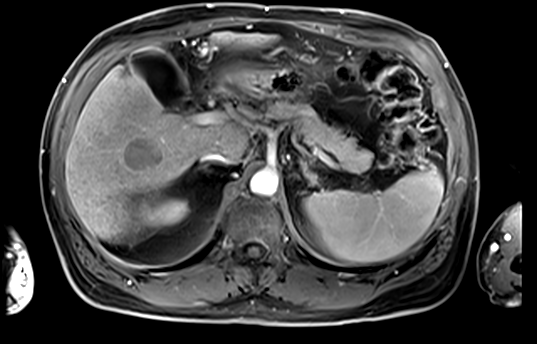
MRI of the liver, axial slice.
T1 fat-sat after contrast, delayed phase.
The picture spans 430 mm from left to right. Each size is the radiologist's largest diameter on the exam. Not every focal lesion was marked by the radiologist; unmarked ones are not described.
Reading: This image shows a 34 mm segment V lesion. It washes out in the delayed phase. The radiologist also recorded an enhancing capsule in the delayed phase.
IMPRESSION: Reading of the full exam: LR-5, definitely HCC. Tissue diagnosis: well differentiated HCC.